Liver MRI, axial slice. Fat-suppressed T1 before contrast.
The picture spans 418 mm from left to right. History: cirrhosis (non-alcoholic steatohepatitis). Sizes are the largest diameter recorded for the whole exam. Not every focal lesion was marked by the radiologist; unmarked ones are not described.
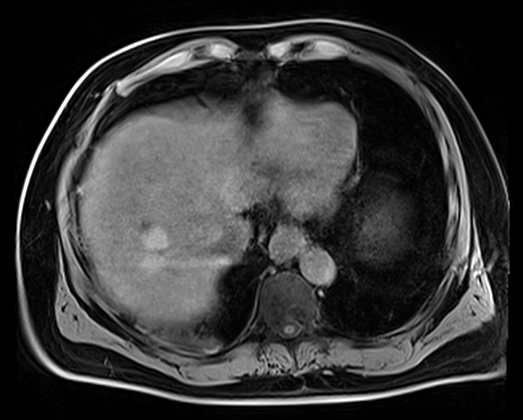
This image shows a lesion of 2.6 cm in segment 8. It is hyperintense on pre-contrast T1.
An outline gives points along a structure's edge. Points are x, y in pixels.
Outline of the lesion: (155, 226) (159, 226) (161, 228) (161, 233) (166, 237) (168, 245) (166, 247) (148, 249) (141, 243) (141, 235) (144, 232) (151, 232). With all sequences, the radiologist's category is LI-RADS LR-3. Recorded as a presumed dysplastic nodule; not diagnosed as HCC.